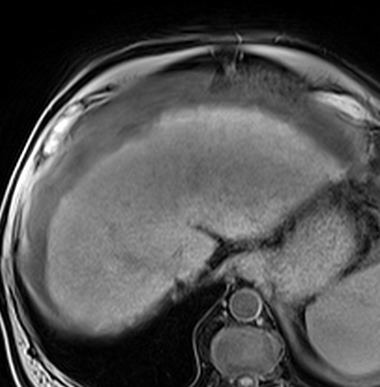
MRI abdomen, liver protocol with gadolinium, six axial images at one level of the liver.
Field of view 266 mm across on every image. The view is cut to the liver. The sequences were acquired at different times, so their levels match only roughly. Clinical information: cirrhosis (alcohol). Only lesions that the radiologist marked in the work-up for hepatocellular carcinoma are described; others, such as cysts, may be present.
Image 1 of 6: Unenhanced T1 fat-sat. A 1.5 cm nodule in segment VII has nearly the same signal as the liver on pre-contrast T1.
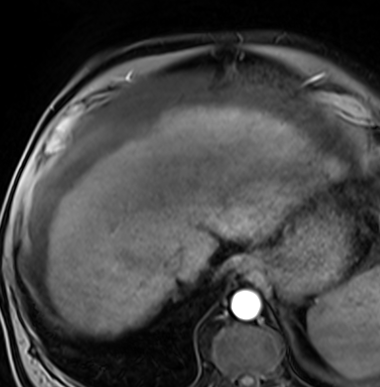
Image 2 of 6: Arterial phase T1 with fat suppression. The nodule has nearly the same signal as the liver in the arterial phase.
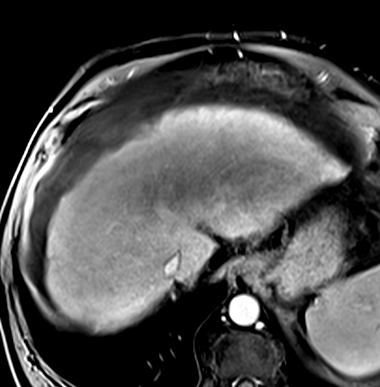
Image 3 of 6: Fat-suppressed T1, portal venous phase. The nodule is about isointense to the liver in the portal venous phase.
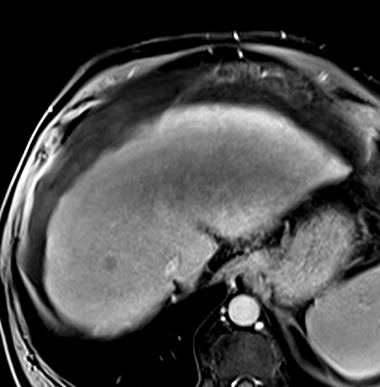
Image 4 of 6: Delayed phase T1 with fat suppression. The nodule washes out in the delayed phase.
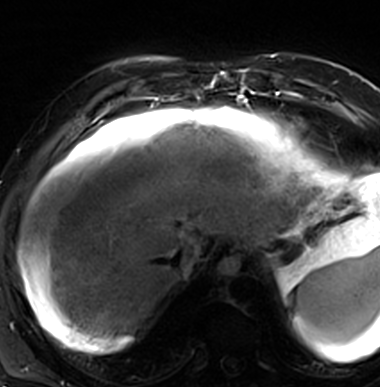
Image 5 of 6: T2 fat-sat. The nodule has nearly the same signal as the liver on T2.
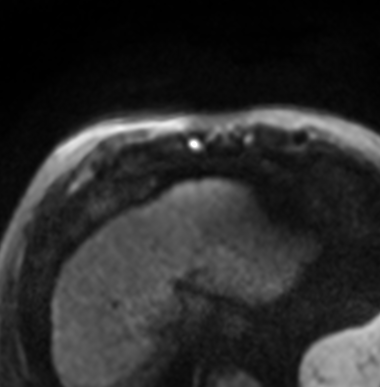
Image 6 of 6: DWI at high b-value, b800. The nodule cannot be told from the liver on high b-value diffusion.
Findings: An enhancing capsule in the delayed phase was recorded for this lesion. Arterial phase hyperenhancement was recorded for this lesion but is not obvious on these images.
Conclusion: 1.5 cm segment VII nodule. Major features: arterial phase hyperenhancement, washout and an enhancing capsule. LI-RADS category LR-5 (definitely HCC). Tissue diagnosis: moderately differentiated HCC.